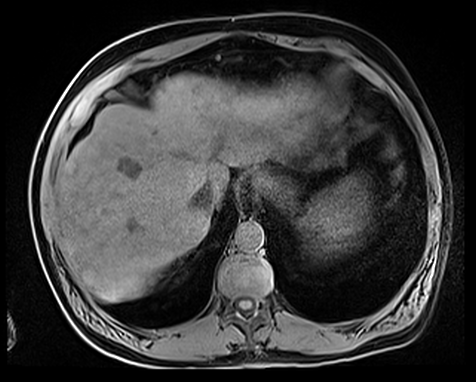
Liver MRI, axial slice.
Unenhanced T1 fat-sat.
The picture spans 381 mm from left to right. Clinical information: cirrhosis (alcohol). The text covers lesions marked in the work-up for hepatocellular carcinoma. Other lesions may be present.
Findings: A 15 mm segment VIII observation is seen. It is mildly hyperintense on pre-contrast T1. It is cut away from its widest part here.
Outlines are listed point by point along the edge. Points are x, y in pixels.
Outline of the observation: (68, 163) (74, 164) (74, 169) (71, 174) (67, 172).
Impression: On the whole exam it was read as LI-RADS category LR-5 (definitely HCC). HCC by imaging criteria.